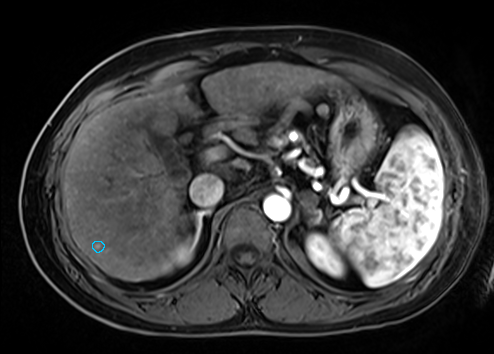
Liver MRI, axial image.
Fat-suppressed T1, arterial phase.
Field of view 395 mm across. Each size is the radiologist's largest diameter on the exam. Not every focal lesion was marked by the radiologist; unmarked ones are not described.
6 mm segment VI observation. It enhances more than the liver in the arterial phase.
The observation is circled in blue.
Reading of the full exam: LR-4 (probably HCC). Recorded as a presumed dysplastic nodule; not diagnosed as HCC.